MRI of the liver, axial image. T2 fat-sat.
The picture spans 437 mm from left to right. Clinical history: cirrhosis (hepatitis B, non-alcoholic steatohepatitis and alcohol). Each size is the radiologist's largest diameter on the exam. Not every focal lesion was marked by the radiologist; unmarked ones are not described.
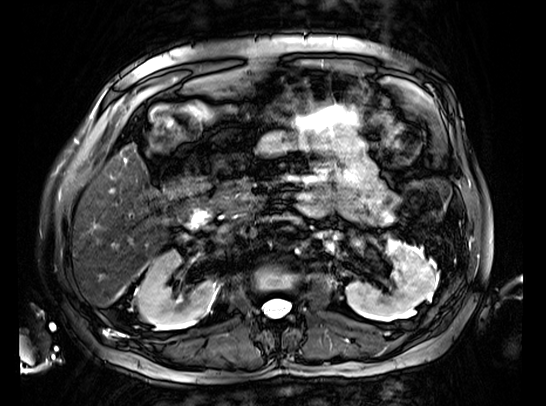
Summary: This patient had no HCC.